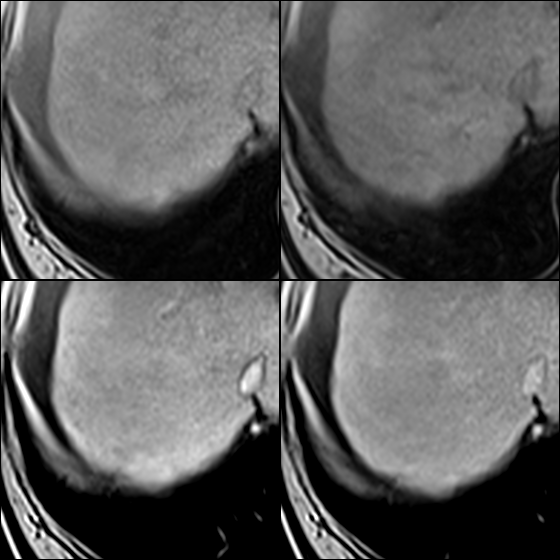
Liver MRI with gadolinium, a panel of four enlarged axial views of the same region.
Tiles from left to right. Upper row: pre-contrast T1; arterial phase. Lower row: portal venous phase; delayed phase.
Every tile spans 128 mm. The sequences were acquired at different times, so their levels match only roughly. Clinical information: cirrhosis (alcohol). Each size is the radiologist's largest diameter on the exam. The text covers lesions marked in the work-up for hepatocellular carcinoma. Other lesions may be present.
FINDINGS: This image shows a lesion of 15 mm in segment 7. It has nearly the same signal as the liver on pre-contrast T1. It has nearly the same signal as the liver in the arterial phase. It has nearly the same signal as the liver in the portal venous phase. It washes out in the delayed phase. An enhancing capsule in the delayed phase was recorded for this lesion. Arterial phase hyperenhancement was recorded for this lesion but is not obvious on these views.
Conclusion: 15 mm segment 7 lesion. LR-5, definitely HCC. Tissue diagnosis: moderately differentiated HCC.